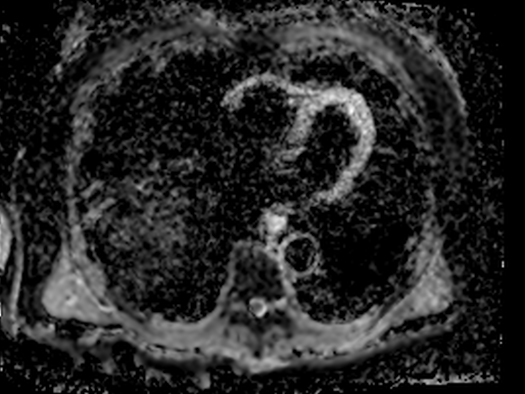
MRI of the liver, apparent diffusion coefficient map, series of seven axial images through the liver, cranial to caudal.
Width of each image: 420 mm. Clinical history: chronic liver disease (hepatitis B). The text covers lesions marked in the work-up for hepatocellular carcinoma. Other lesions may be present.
(1/7)
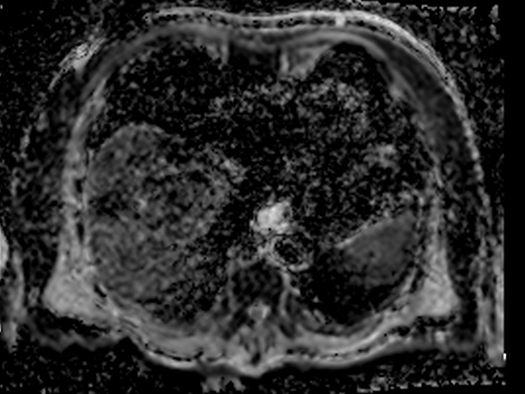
(2/7)
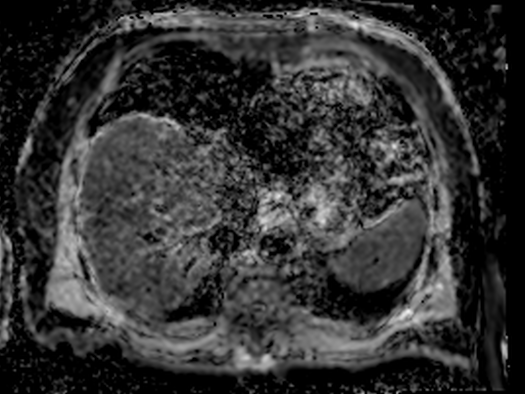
(3/7)
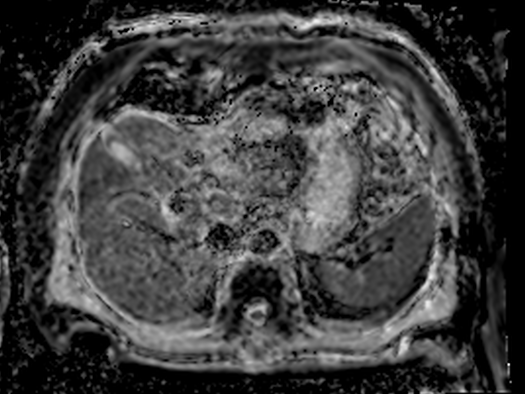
(4/7)
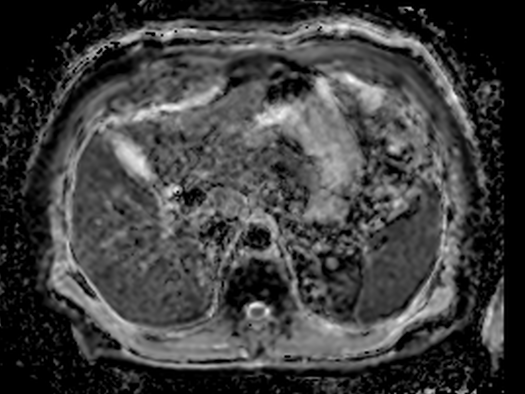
(5/7)
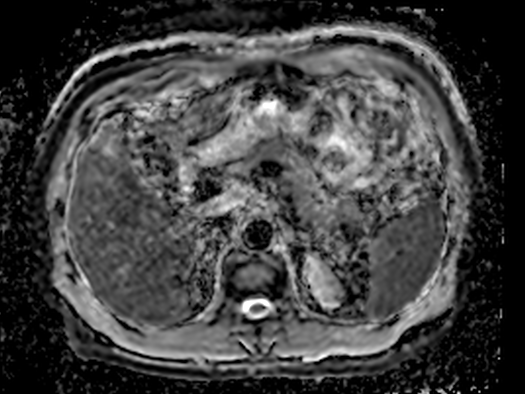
(6/7)
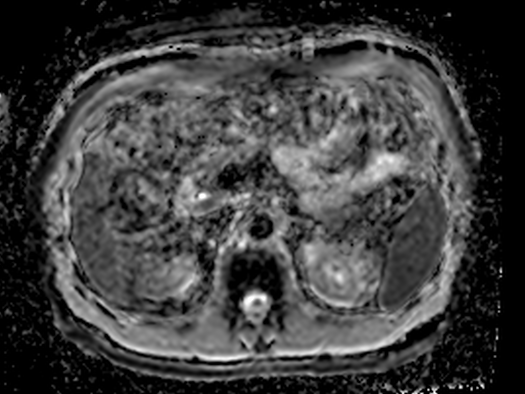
(7/7)
- Impression: This patient had no HCC.